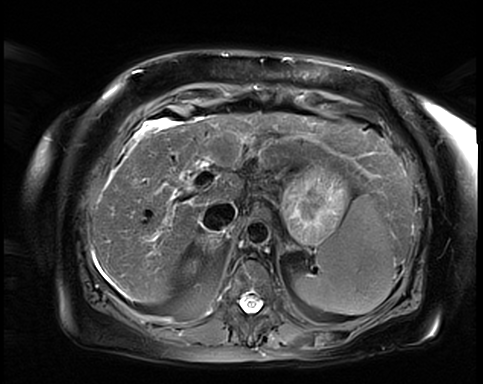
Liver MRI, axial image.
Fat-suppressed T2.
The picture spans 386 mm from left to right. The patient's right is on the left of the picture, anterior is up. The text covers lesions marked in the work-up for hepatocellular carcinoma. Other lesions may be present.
Findings: 4.4 cm segment 4 lesion. It can be seen on T2. It is cut away from its widest part here.
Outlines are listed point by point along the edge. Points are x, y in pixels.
Outline of the lesion: 225,133 235,134 240,142 241,147 236,160 232,164 228,166 219,166 211,158 208,152 208,146 215,137.
IMPRESSION: Reading of the full exam: LI-RADS category LR-5 (definitely HCC). Diagnosed as hepatocellular carcinoma on imaging.